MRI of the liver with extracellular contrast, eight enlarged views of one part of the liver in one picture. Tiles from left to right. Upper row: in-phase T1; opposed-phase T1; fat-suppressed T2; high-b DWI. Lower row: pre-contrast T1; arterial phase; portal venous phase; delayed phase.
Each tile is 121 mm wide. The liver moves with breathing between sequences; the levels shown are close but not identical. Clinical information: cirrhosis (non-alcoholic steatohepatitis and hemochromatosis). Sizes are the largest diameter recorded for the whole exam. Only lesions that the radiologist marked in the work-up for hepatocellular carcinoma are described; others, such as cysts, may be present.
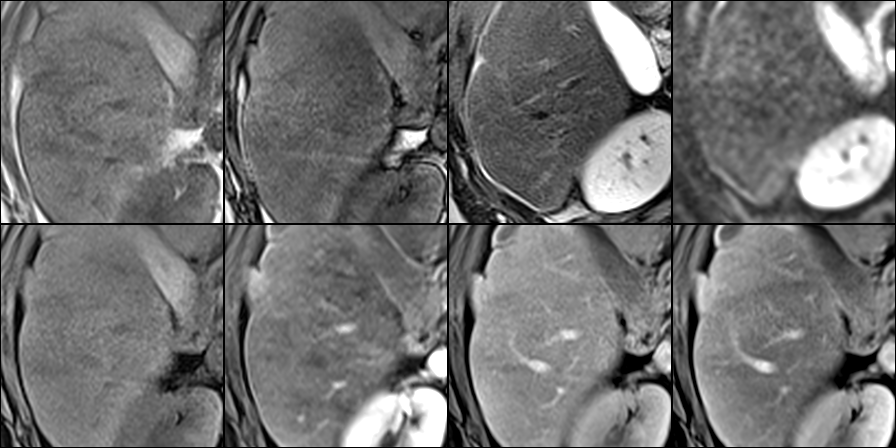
IMPRESSION: No hepatocellular carcinoma was diagnosed in this patient.